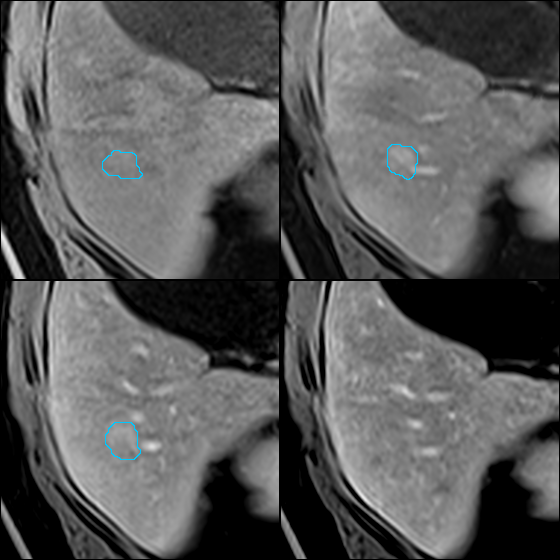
Hepatic MRI with an extracellular gadolinium agent, a panel of four enlarged axial views of the same region.
Top row, left to right: pre-contrast T1; arterial phase. Bottom row: portal venous phase; delayed phase.
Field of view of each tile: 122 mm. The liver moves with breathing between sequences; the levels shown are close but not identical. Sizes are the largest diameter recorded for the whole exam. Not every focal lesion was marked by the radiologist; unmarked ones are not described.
Reading: There is a lesion of 21 mm in segment VI. It has nearly the same signal as the liver on pre-contrast T1. It is hyperenhancing in the arterial phase. It does not wash out in the portal venous phase and has no enhancing capsule. It is not visible in the delayed phase.
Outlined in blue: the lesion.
Summary: 21 mm segment VI lesion. LR-3, intermediate probability of malignancy. The major features alone would give LR-4; the radiologist chose one step lower. Recorded as a presumed dysplastic nodule; not diagnosed as HCC.